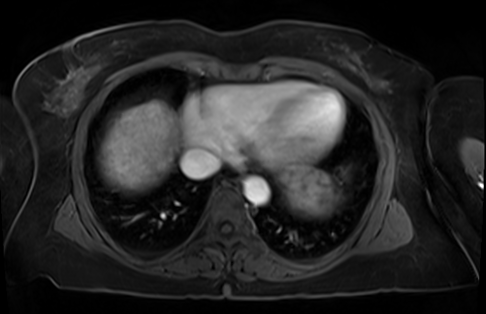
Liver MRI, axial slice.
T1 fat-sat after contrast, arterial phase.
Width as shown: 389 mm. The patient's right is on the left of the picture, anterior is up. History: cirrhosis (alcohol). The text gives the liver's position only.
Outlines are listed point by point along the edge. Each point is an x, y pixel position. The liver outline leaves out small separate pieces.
Liver outline: 150,103 160,103 174,115 176,120 176,138 170,152 168,162 157,175 141,185 131,186 119,183 110,172 108,164 108,138 123,114 129,110 139,108.